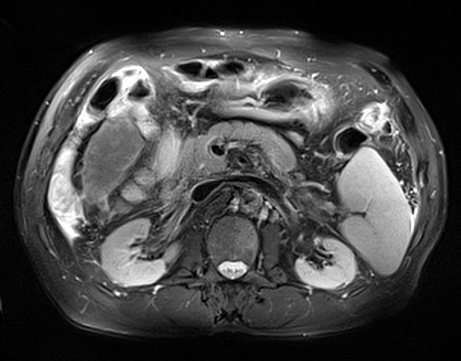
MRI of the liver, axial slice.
T2 fat-sat.
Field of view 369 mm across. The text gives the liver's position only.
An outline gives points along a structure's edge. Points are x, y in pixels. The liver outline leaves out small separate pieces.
Liver outline: (126, 119) (136, 125) (137, 132) (142, 142) (140, 151) (119, 181) (105, 195) (97, 200) (90, 201) (86, 194) (85, 158) (91, 145) (91, 141) (94, 135) (100, 131) (107, 122) (116, 124).